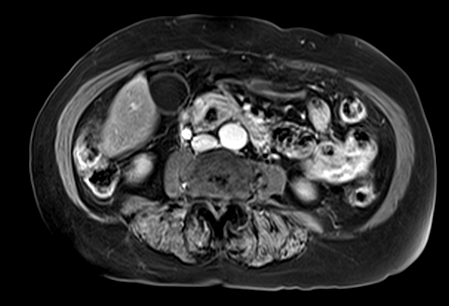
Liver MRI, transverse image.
Fat-suppressed T1, portal venous phase.
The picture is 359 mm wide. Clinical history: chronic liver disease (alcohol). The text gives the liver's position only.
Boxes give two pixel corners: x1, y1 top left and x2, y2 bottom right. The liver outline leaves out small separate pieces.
Bounding box of the liver: x1=99 y1=74 x2=157 y2=156.